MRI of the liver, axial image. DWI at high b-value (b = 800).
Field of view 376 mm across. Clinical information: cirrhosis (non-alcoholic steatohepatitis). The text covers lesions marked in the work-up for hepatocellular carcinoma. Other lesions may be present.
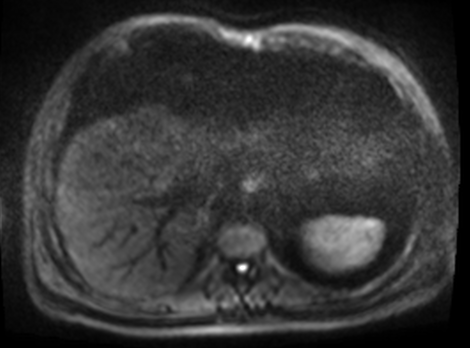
IMPRESSION: No hepatocellular carcinoma was diagnosed in this patient.